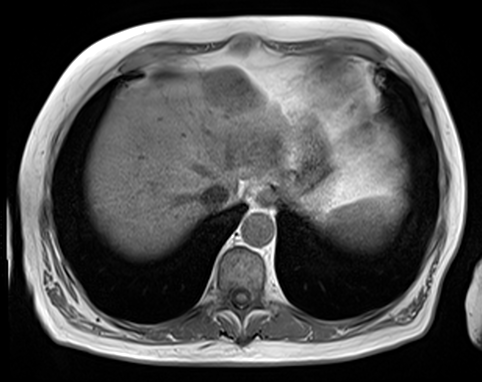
Hepatic MRI, dual-echo T1, three levels, in-phase then opposed-phase.
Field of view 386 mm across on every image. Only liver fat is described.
Image 1: T1 in-phase.
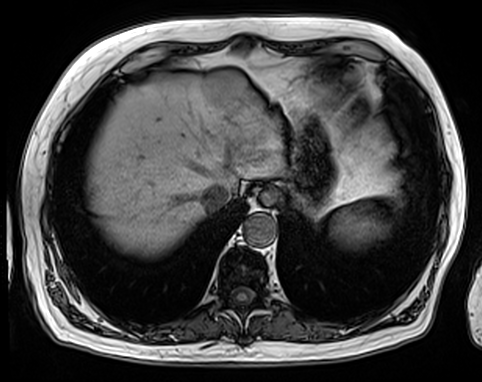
Image 2: T1 out-of-phase.
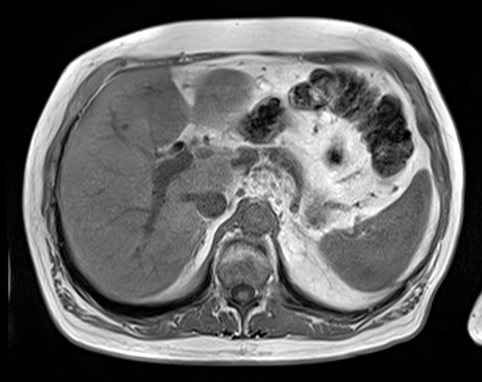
Image 3: In-phase T1.
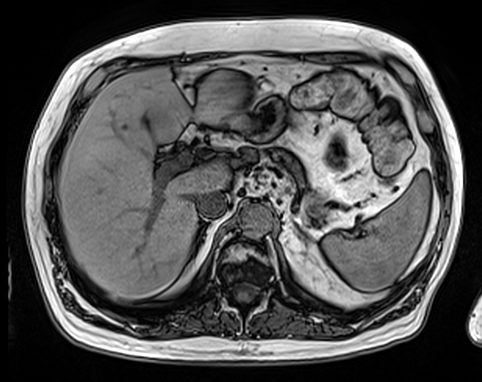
Image 4: Opposed-phase T1.
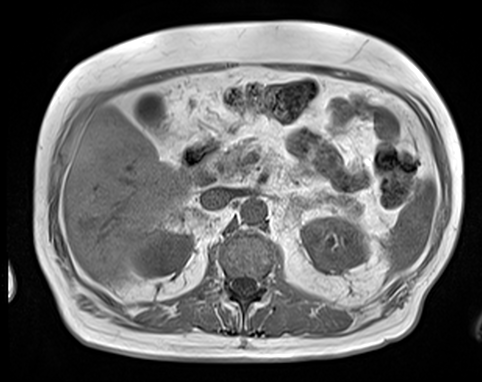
Image 5: In-phase T1.
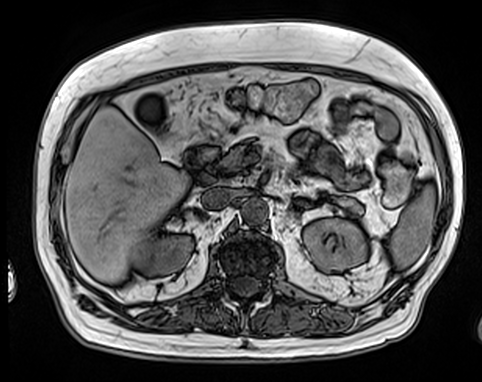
Image 6: Opposed-phase T1.
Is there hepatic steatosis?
No hepatic steatosis was recorded. The liver keeps its signal on the opposed-phase images.